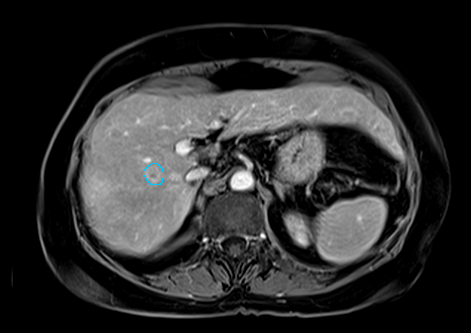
MRI of the liver, transverse image.
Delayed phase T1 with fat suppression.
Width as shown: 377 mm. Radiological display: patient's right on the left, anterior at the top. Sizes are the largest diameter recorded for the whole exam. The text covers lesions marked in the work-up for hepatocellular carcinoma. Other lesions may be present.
FINDINGS: 16 mm observation in segment VIII. It shows no washout in the delayed phase and has an enhancing capsule.
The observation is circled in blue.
IMPRESSION: Recorded diagnosis: HCC.